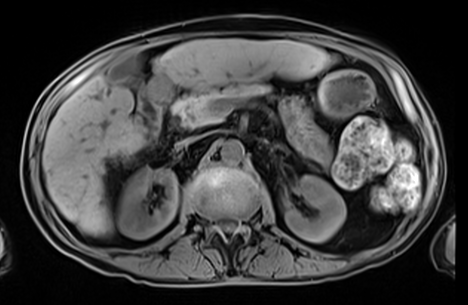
MRI abdomen, liver protocol, transverse image.
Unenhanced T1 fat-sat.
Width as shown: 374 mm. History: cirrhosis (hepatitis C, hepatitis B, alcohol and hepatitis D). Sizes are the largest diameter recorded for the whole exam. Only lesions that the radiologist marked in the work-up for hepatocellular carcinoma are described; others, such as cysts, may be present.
This image shows a 26 mm nodule in segment 3. It has low signal on pre-contrast T1. Nodule of 12 mm in segment 3. It has low signal on pre-contrast T1.
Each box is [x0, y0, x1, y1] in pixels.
Position of the 26 mm nodule in segment 3: [146, 78, 174, 104]. The 12 mm nodule in segment 3 lies within [161, 59, 169, 70].